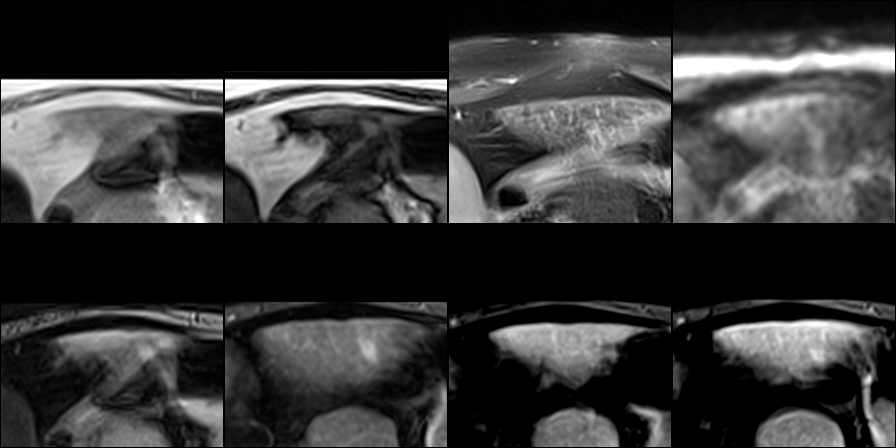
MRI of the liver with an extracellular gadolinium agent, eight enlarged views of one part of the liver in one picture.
Top row, left to right: in-phase T1; opposed-phase T1; fat-suppressed T2; high-b DWI. Bottom row: pre-contrast T1; arterial phase; portal venous phase; delayed phase.
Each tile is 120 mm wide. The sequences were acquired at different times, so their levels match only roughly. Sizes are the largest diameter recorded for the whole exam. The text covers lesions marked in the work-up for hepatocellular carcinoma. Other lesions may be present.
A 12 mm lesion in segment III is seen. It is slightly brighter than the liver on T2. It is visible on pre-contrast T1. It is hyperenhancing in the arterial phase. It shows washout in the portal venous phase and shows no capsule. It is about isointense to the liver in the delayed phase. It has no correlate on high b-value diffusion.
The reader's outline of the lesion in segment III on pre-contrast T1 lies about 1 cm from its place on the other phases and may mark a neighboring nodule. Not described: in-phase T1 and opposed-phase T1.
LI-RADS LR-5. Diagnosed as hepatocellular carcinoma on imaging.